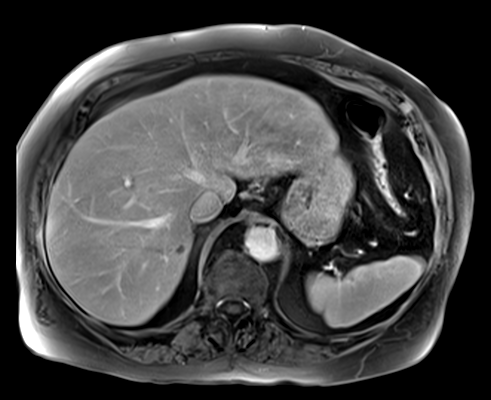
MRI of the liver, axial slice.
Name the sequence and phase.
Delayed phase T1 with fat suppression.
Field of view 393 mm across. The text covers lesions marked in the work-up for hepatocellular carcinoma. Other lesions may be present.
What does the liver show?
A lesion of 12 mm in segment 6 is seen. It is darker than the liver in the delayed phase (washout). The radiologist also recorded an enhancing capsule in the delayed phase.
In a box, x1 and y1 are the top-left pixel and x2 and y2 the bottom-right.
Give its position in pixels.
Bounding box of the lesion: x1=175 y1=244 x2=184 y2=254.